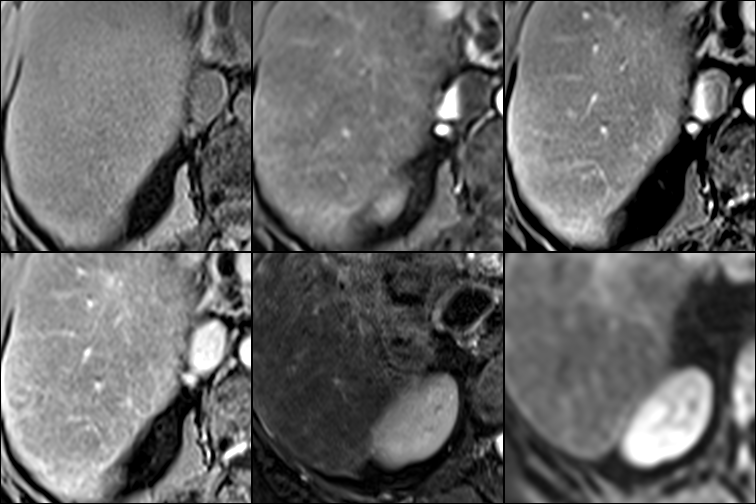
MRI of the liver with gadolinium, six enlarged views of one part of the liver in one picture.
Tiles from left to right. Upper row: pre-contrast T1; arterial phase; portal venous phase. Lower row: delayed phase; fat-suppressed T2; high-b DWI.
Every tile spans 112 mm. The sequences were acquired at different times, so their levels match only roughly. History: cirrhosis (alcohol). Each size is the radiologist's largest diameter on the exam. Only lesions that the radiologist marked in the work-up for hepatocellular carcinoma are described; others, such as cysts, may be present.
No HCC was found on this exam.